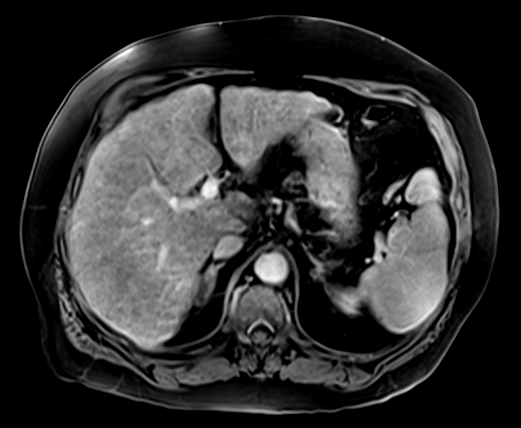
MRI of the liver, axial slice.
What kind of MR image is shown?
Delayed phase T1 with fat suppression.
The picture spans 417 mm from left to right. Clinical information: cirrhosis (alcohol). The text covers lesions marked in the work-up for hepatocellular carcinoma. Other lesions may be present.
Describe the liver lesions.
1.4 cm segment 5 lesion. It has nearly the same signal as the liver in the delayed phase and has an enhancing capsule. This slice passes off its center. Washout in the delayed phase was recorded for this lesion and is subtle at most on this image. There is a 1.5 cm lesion in segment 4. It has nearly the same signal as the liver in the delayed phase and has no enhancing capsule. It is cut away from its widest part here. Washout in the delayed phase was recorded for this lesion and is subtle at most on this image.
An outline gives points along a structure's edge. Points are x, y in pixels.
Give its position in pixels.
Outline of the lesion in segment 5: 136,199 140,200 142,203 142,207 140,209 133,209 131,207 133,201. The outline of the lesion in segment 4 runs through 166,161 170,161 172,163 171,170 167,170 165,168 164,162.